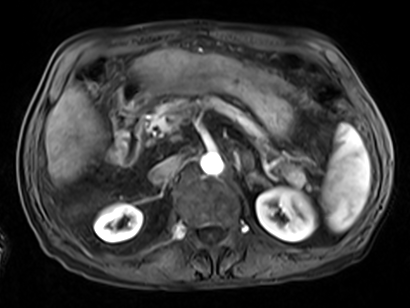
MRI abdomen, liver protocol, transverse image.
Arterial phase T1 with fat suppression.
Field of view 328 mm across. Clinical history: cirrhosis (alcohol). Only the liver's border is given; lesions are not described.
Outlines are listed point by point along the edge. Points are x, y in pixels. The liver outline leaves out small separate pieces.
The liver's border passes through 76,84 81,86 89,100 94,105 102,130 101,144 90,162 77,175 67,181 59,181 52,174 50,167 49,149 46,140 46,124 49,114 61,101 63,95. A separate part of the liver in this plane: 166,50 178,50 198,56 220,57 246,70 273,77 290,85 321,109 308,108 291,94 280,91 272,86 247,83 240,79 222,75 189,83 155,87 143,85 142,83 145,79 144,78 133,77 130,74 130,68 135,59.